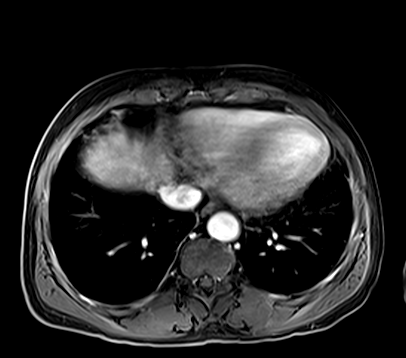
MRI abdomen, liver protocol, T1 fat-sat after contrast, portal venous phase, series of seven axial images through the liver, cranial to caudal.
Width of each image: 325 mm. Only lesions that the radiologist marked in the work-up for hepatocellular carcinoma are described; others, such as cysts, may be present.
Image 1 of 7
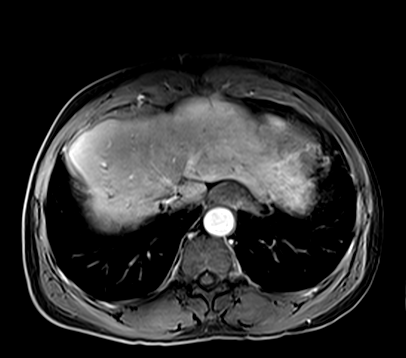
Image 2 of 7
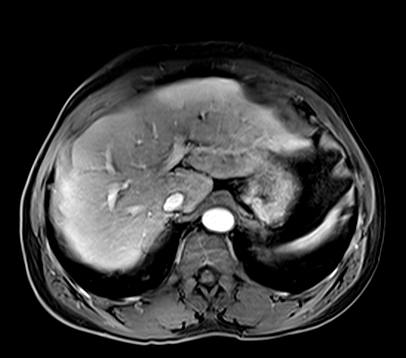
Image 3 of 7
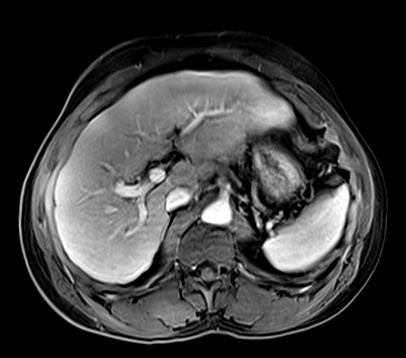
Image 4 of 7
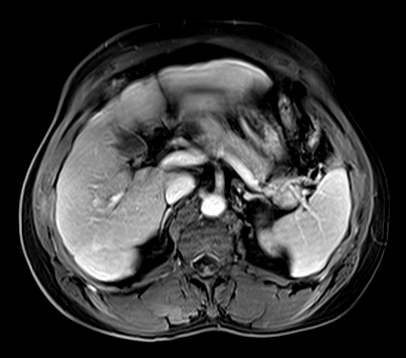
Image 5 of 7
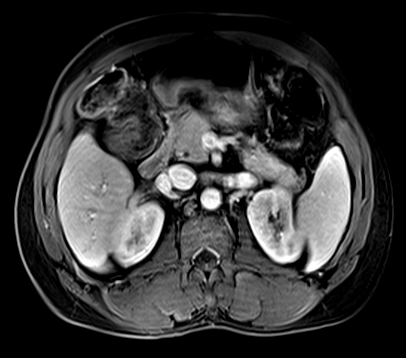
Image 6 of 7
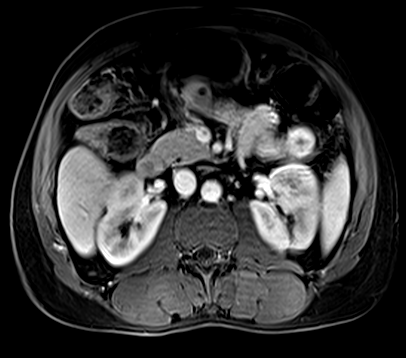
Image 7 of 7
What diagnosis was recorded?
No HCC was found on this exam. The liver is cirrhotic.